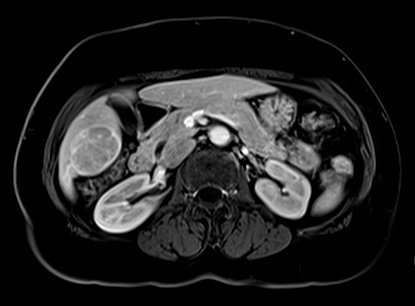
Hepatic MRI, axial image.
Portal venous phase T1 with fat suppression.
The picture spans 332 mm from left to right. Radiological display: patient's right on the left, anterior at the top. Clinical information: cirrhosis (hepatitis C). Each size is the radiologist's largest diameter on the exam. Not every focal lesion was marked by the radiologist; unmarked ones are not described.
Reading: This image shows a 47 mm segment V lesion. It washes out in the portal venous phase and is bordered by an enhancing capsule.
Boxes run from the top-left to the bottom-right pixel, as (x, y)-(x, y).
Bounding box of the lesion: (69, 126)-(119, 175).
Summary: On the whole exam it was read as LR-5, definitely HCC. Biopsy showed well differentiated hepatocellular carcinoma.